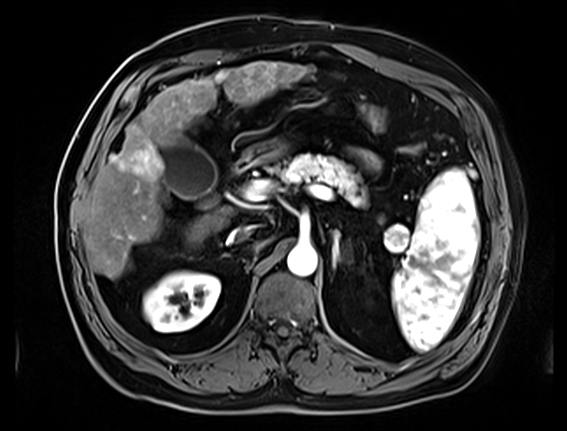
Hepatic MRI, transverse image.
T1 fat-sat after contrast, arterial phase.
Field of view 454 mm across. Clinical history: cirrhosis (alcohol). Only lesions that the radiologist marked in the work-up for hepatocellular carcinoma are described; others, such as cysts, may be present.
FINDINGS: There is an observation of 48 mm in segment 5. It shows arterial phase hyperenhancement.
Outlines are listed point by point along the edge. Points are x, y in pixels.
The outline of the observation runs through 139,149 154,150 164,163 164,172 153,181 147,181 130,172 119,171 109,162 111,154 116,154 121,157 129,157.
Conclusion: With all sequences, the radiologist's category is LR-5 (definitely HCC). Biopsy: well differentiated hepatocellular carcinoma.